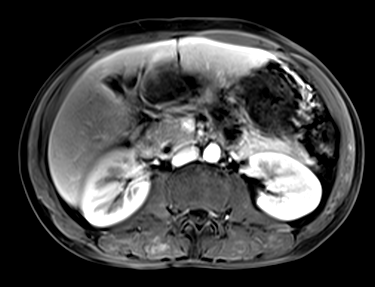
Liver MRI, axial image.
Fat-suppressed T1, portal venous phase.
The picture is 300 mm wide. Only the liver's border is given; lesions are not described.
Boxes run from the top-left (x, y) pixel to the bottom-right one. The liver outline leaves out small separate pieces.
The liver lies within (49, 38) to (269, 208).